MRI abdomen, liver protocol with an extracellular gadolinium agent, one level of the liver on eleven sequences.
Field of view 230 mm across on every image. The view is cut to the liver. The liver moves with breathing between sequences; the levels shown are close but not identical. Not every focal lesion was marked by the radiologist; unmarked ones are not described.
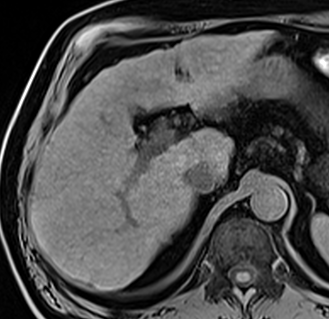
Image 1: Fat-suppressed T1 before contrast. A lesion of 10 mm in segment III has low signal on pre-contrast T1.
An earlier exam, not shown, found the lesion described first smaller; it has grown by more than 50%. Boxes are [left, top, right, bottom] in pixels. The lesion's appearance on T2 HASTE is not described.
The lesion lies within [192, 67, 202, 76].
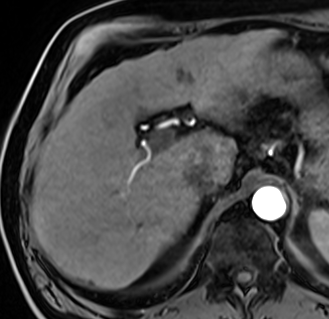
Image 2: Arterial phase, first of three in one breath-hold.
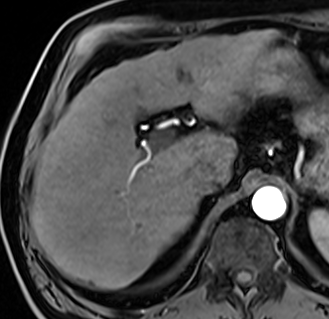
Image 3: Arterial phase, second of three in one breath-hold.
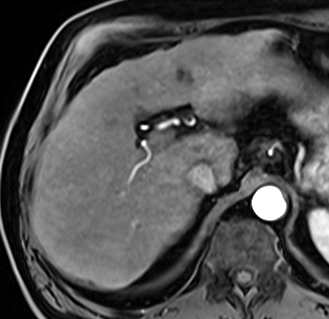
Image 4: Arterial phase, third of three in one breath-hold. The lesion shows faint arterial phase hyperenhancement. Bounding box of the lesion: [195, 67, 202, 75].
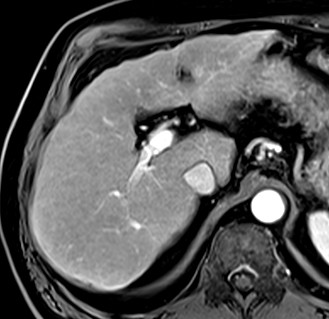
Image 5: Portal venous phase T1 with fat suppression. The lesion is brighter than the liver in the portal venous phase. Position of the lesion: [194, 68, 202, 75].
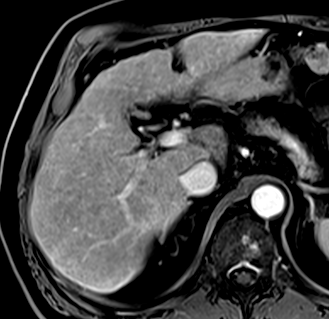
Image 6: Delayed phase T1 with fat suppression. The lesion has nearly the same signal as the liver in the delayed phase and has an enhancing capsule. Bounding box of the lesion: [191, 63, 200, 73].
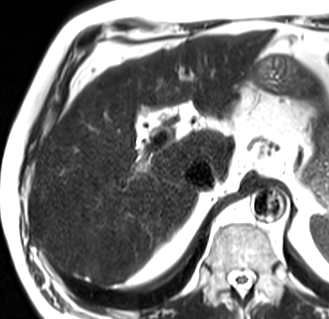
Image 7: Single-shot T2 without fat suppression.
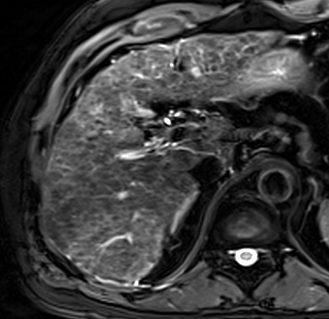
Image 8: T2 fat-sat. The lesion is hyperintense on T2. Position of the lesion: [191, 66, 201, 77].
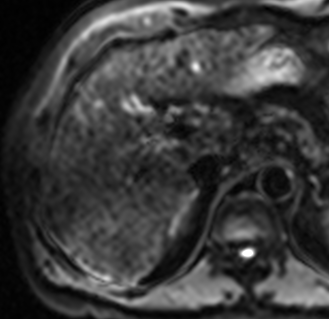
Image 9: DWI at low b-value, b50. Position of the lesion: [191, 63, 199, 72].
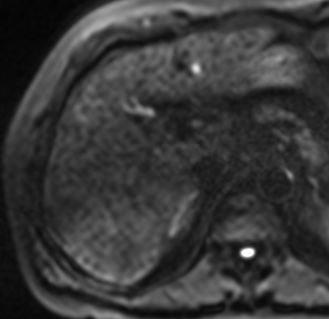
Image 10: Diffusion-weighted, high b-value (b = 800 s/mm²). The lesion is markedly hyperintense on high b-value diffusion. Bounding box of the lesion: [191, 63, 199, 72].
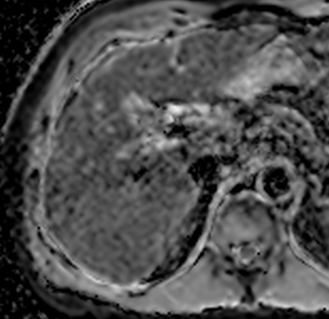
Image 11: Apparent diffusion coefficient map. The lesion can be seen on the ADC map. Position of the lesion: [189, 67, 199, 74].
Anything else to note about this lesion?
Washout was recorded for this lesion and is subtle at most on these images.
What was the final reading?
Lesion of 10 mm in segment III. Major LI-RADS features recorded: arterial phase hyperenhancement, washout, an enhancing capsule and threshold growth. LI-RADS LR-5. Diagnosed as hepatocellular carcinoma on imaging.